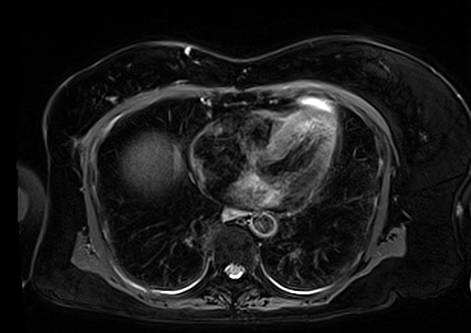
MRI of the liver, T2 fat-sat, series of seven axial images through the liver, cranial to caudal.
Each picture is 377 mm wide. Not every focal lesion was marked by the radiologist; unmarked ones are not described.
Image 1
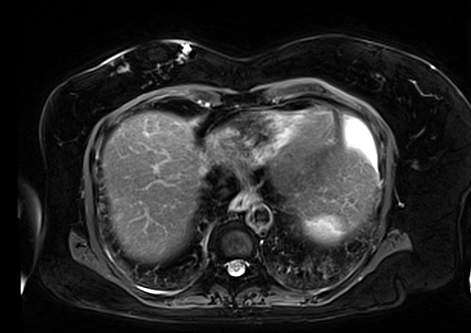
Image 2
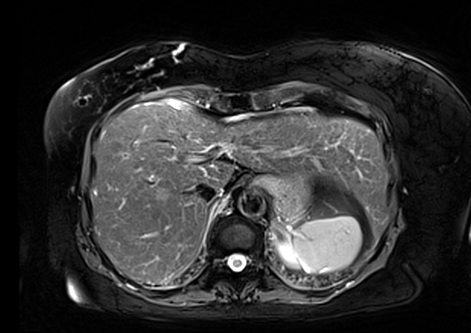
Image 3: A 16 mm observation in segment 8 is hyperintense on T2.
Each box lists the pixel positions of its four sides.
Bounding box of the observation: left=157, top=188, right=167, bottom=200.
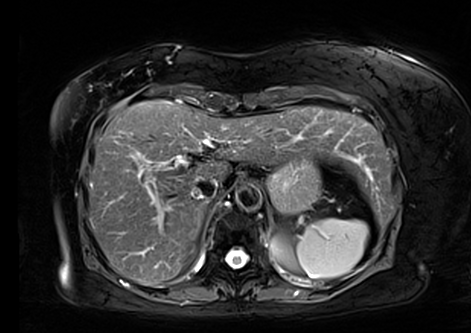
Image 4
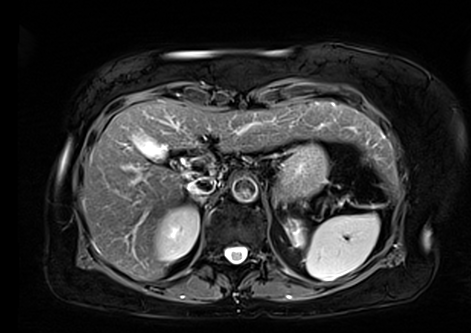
Image 5
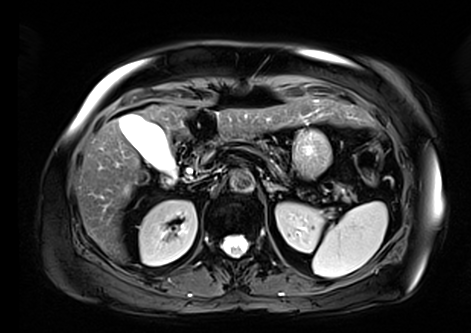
Image 6
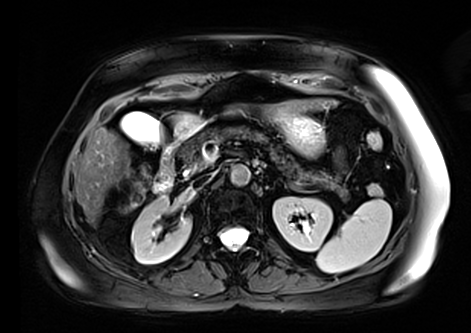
Image 7
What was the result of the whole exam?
Marked on the whole exam (one): 16 mm segment 8 observation, recorded as HCC. Single tumor, very early stage by the Barcelona criteria. The liver is cirrhotic. The radiologist recorded mild cirrhotic distortion.